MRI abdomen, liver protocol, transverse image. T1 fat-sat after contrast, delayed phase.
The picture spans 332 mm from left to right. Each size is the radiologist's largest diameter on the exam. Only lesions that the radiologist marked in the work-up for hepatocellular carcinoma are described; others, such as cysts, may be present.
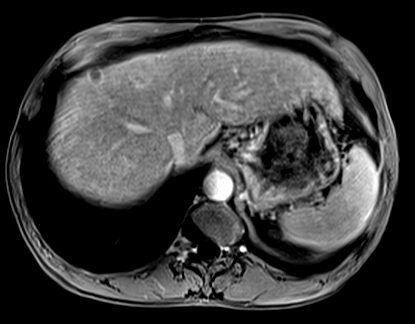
Reading: There is a 17 mm lesion in segment VIII. It shows washout in the delayed phase. The radiologist also recorded an enhancing capsule in the delayed phase.
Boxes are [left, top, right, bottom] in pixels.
Bounding box of the lesion: [88, 68, 103, 86].
Impression: With all sequences, the radiologist's category is LR-5 (definitely HCC). HCC by imaging criteria.